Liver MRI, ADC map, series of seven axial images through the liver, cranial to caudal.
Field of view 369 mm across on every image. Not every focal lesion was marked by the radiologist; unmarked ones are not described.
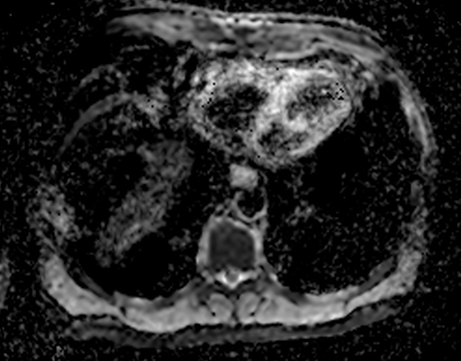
Image 1 of 7
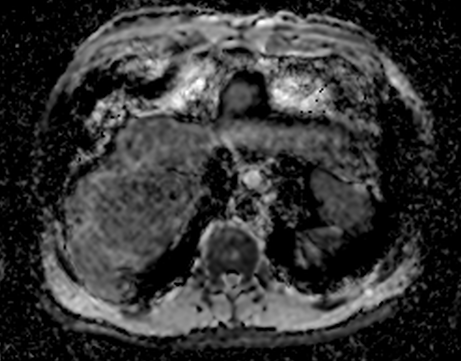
Image 2 of 7
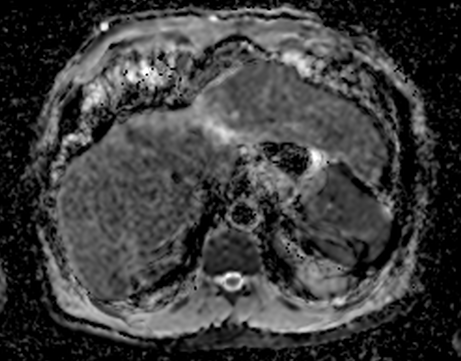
Image 3 of 7
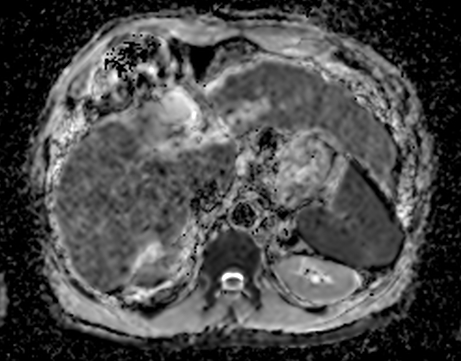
Image 4 of 7
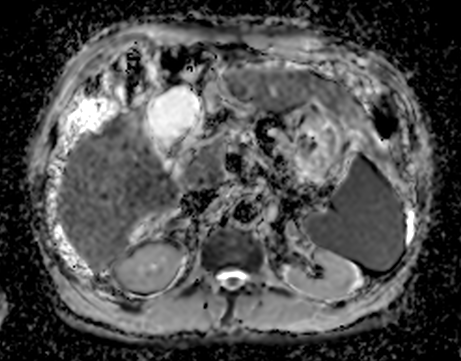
Image 5 of 7
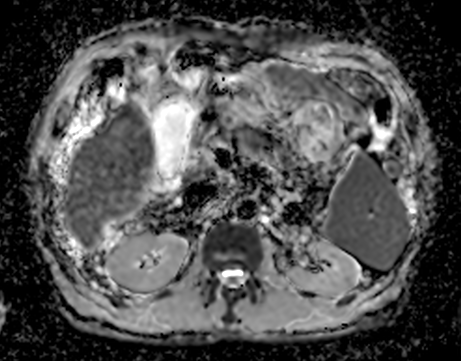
Image 6 of 7
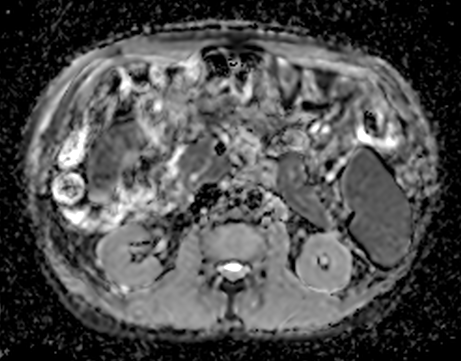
Image 7 of 7: A lesion of 23 mm in segment VI is visible on the ADC map.
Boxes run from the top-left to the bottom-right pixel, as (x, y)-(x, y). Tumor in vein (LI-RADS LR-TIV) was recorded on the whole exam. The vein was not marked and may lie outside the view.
The lesion in segment VI lies within (92, 174)-(113, 190).
Description: The lesion of 16 mm in segment VII is not visible on the ADC map.
Summary: Marked on the whole exam (two): lesion of 16 mm in segment VII, LR-3, presumed dysplastic nodule; 23 mm lesion in segment VI, recorded as HCC. Recorded pattern: single tumor; Barcelona criteria: early stage. Background: cirrhosis. Background liver as recorded for the exam: extensive cirrhotic distortion and varices as a sign of portal hypertension.